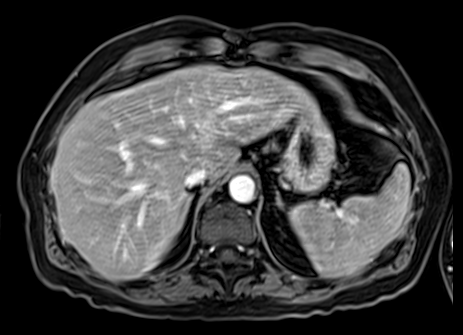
MRI abdomen, liver protocol, axial image.
Fat-suppressed T1, delayed phase.
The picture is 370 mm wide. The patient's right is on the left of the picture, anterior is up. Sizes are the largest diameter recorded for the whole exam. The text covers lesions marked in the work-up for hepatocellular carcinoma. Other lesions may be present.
Lesion in segments II and IV. It has nearly the same signal as the liver in the delayed phase. The radiologist also recorded an enhancing capsule in the delayed phase. Washout in the delayed phase was recorded for this lesion and is subtle at most on this image.
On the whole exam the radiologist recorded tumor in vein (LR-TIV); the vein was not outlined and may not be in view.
Biopsy: well differentiated hepatocellular carcinoma.